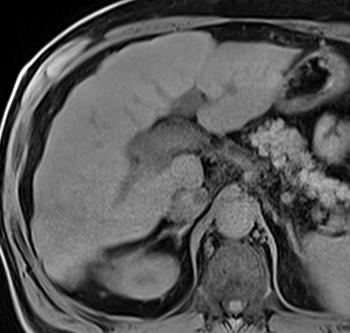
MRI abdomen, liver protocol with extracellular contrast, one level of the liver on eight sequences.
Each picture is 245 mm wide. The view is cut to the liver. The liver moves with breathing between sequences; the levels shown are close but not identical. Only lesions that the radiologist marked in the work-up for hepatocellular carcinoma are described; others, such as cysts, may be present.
Image 1 of 8: Fat-suppressed T1 before contrast. A lesion of 1.6 cm in segment III is about isointense to the liver on pre-contrast T1.
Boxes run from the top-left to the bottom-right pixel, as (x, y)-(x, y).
Bounding box of the lesion: (206, 84)-(222, 100).
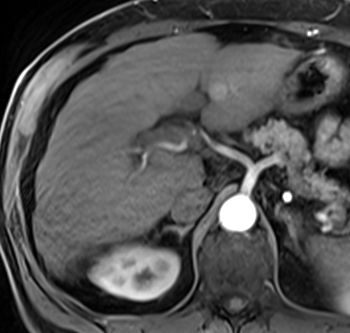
Image 2 of 8: First of three arterial acquisitions.
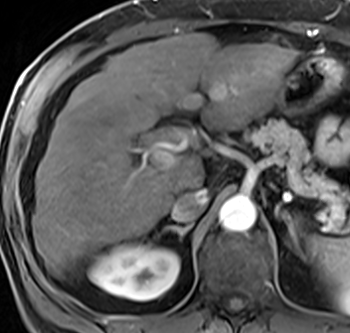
Image 3 of 8: Arterial phase, second of three in one breath-hold.
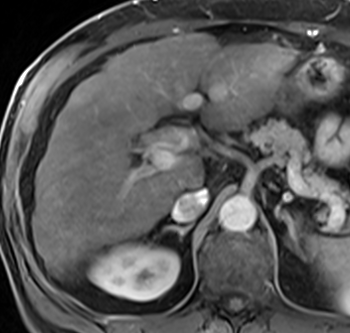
Image 4 of 8: Third of three arterial acquisitions. The lesion is hyperenhancing in the arterial phase. The lesion lies within (209, 84)-(227, 102).
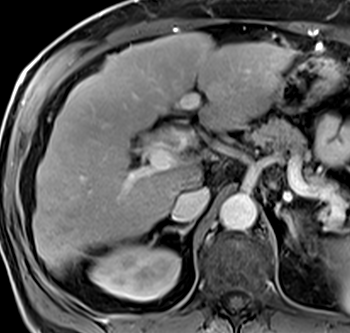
Image 5 of 8: Fat-suppressed T1, portal venous phase. The lesion shows no washout in the portal venous phase and shows no capsule. Bounding box of the lesion: (206, 83)-(227, 102).
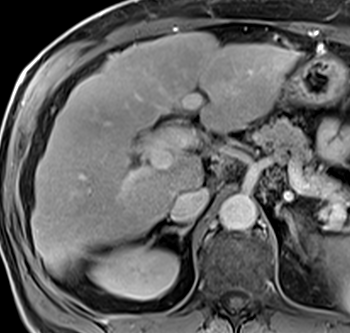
Image 6 of 8: Fat-suppressed T1, delayed phase. The lesion does not wash out in the delayed phase. Bounding box of the lesion: (208, 83)-(227, 100).
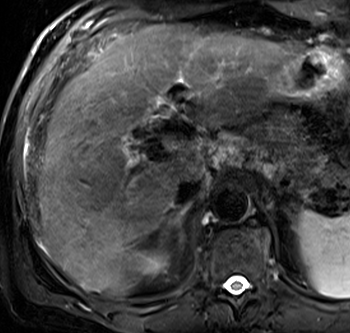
Image 7 of 8: T2 fat-sat. The lesion is slightly brighter than the liver on T2. Position of the lesion: (192, 74)-(213, 95).
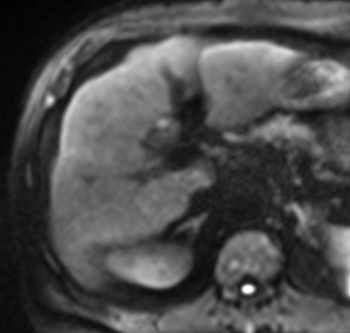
Image 8 of 8: DWI at high b-value (b = 600 s/mm²). The lesion is slightly brighter than the liver on high b-value diffusion. Bounding box of the lesion: (210, 83)-(230, 102).
- Impression: 1.6 cm lesion in segment III. Major features: arterial phase hyperenhancement. LI-RADS LR-4. The major features alone give LR-3; ancillary features allow a step up to LR-4. Biopsy: moderately differentiated hepatocellular carcinoma.